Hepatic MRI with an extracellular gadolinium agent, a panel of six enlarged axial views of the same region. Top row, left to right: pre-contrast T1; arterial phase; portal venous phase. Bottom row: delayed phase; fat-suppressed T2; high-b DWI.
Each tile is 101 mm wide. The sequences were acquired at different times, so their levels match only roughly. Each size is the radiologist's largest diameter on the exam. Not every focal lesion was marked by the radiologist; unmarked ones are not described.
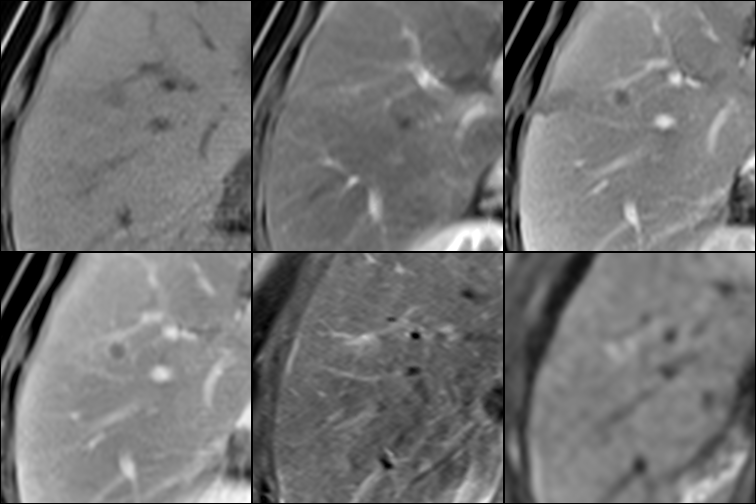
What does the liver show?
This image shows an observation of 12 mm in segment 8. It has low signal on pre-contrast T1. It enhances at its periphery in the arterial phase. It is darker than the liver in the portal venous phase. It is darker than the liver in the delayed phase. It is mildly hyperintense on T2. It is mildly hyperintense on high b-value diffusion. The radiologist also recorded an enhancing capsule.
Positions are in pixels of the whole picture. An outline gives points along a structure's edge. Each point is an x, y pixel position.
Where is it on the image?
On the portal venous phase tile, the outline of the observation runs through (618, 89) (625, 89) (631, 95) (628, 108) (612, 105) (612, 92).
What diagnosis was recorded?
Observation of 12 mm in segment 8. Major LI-RADS features recorded: an enhancing capsule. Further features on the exam: fat in the lesion. LR-4 (probably HCC). The major features alone give LR-3; ancillary features allow a step up to LR-4. Biopsy: moderately differentiated hepatocellular carcinoma.